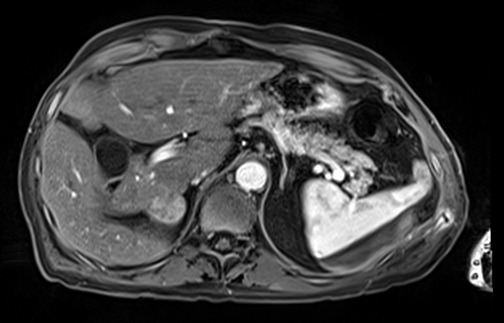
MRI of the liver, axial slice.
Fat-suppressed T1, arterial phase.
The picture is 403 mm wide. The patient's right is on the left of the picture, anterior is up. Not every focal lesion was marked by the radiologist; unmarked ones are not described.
Description: There is a 35 mm segment 7 observation. It shows arterial phase hyperenhancement.
Summary: With all sequences, the radiologist's category is LR-5, definitely HCC. Biopsy: well differentiated hepatocellular carcinoma.